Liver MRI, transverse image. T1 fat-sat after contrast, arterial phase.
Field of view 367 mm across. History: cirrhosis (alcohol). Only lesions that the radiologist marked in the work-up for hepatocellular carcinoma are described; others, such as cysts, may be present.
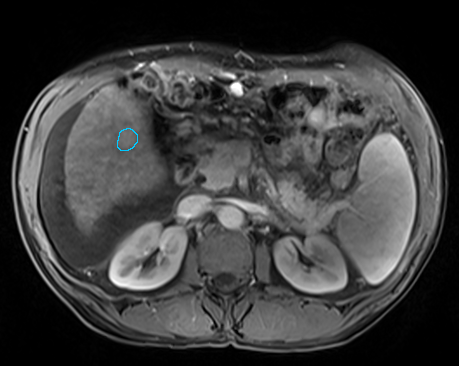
Findings: An 18 mm lesion in segment 5 is seen. It is hyperintense in the arterial phase.
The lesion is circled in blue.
Conclusion: With all sequences, the radiologist's category is LI-RADS LR-5. HCC by imaging criteria.